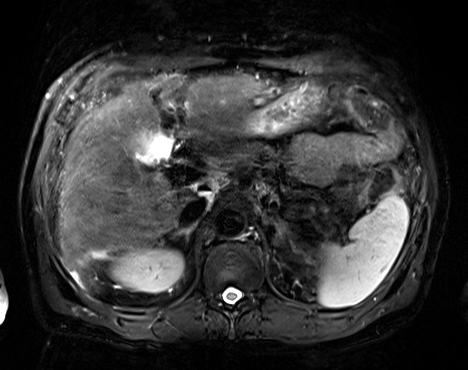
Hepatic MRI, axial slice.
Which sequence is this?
Fat-suppressed T2.
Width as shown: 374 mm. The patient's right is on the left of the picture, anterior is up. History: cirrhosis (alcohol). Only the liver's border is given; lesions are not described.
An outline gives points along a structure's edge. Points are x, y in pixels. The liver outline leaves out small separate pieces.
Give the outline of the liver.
The outline of the liver runs through (231, 80) (247, 81) (261, 95) (243, 112) (236, 128) (229, 135) (208, 141) (192, 124) (189, 111) (175, 95) (170, 94) (160, 99) (155, 105) (158, 112) (158, 125) (149, 132) (136, 137) (130, 147) (129, 154) (132, 162) (140, 165) (145, 173) (160, 174) (163, 176) (168, 190) (187, 192) (193, 196) (193, 199) (182, 206) (176, 220) (165, 228) (153, 243) (147, 246) (97, 252) (90, 260) (89, 266) (74, 260) (68, 250) (63, 233) (61, 204) (73, 144) (77, 131) (82, 124) (88, 118) (143, 86) (179, 83) (187, 88) (206, 81) (221, 83).